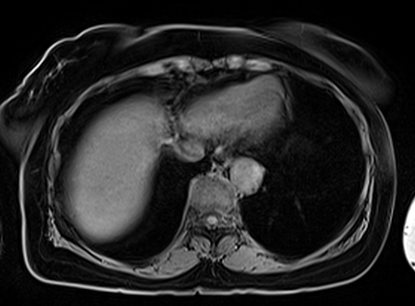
Liver MRI, fat-suppressed T1 before contrast, series of seven axial images through the liver, cranial to caudal.
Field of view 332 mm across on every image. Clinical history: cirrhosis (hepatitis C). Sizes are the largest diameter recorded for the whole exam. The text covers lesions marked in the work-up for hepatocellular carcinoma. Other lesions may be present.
Image 1
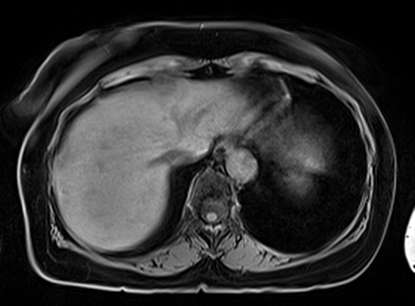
Image 2
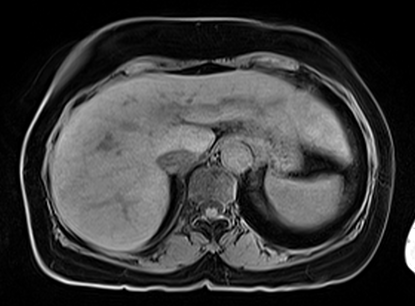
Image 3
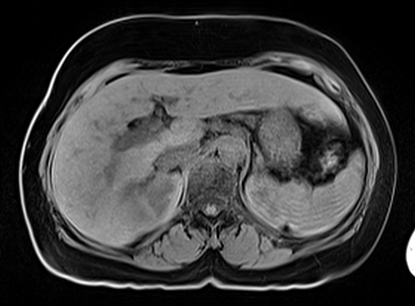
Image 4
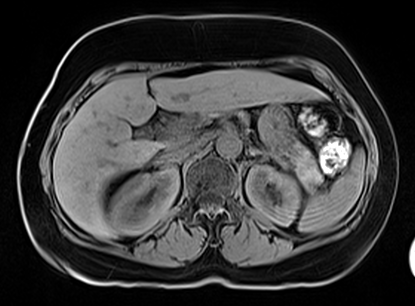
Image 5
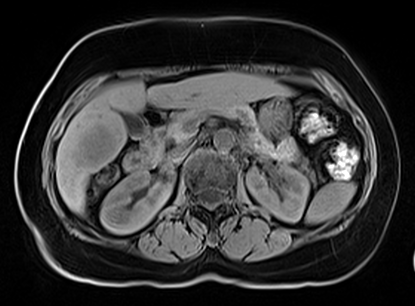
Image 6: A mass of 47 mm in segment V has low signal on pre-contrast T1.
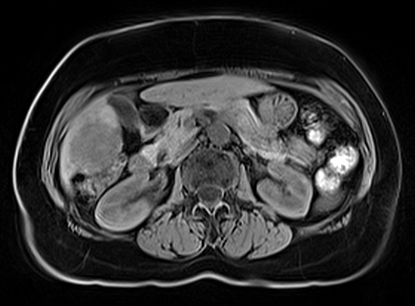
Image 7: The mass is seen again.
IMPRESSION: One lesion marked on this exam: 47 mm mass in segment V, LR-5, biopsy-proven HCC. Single tumor, early stage by the Barcelona criteria. Background liver as recorded for the exam: mild cirrhotic distortion.